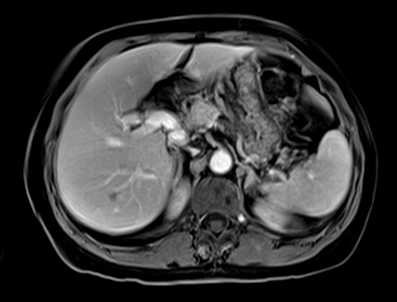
MRI abdomen, liver protocol, axial image.
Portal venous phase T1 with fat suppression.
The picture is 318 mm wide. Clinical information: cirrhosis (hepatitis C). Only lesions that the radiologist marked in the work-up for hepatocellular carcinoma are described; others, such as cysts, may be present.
- Findings: Nodule of 1.4 cm in segment 6. It shows washout in the portal venous phase. This slice passes off its center.
- Impression: On the whole exam it was read as LR-M (probably or definitely malignant, not specific for HCC). Tissue diagnosis: moderately differentiated HCC.